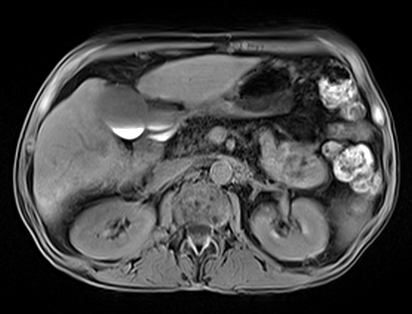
Hepatic MRI, transverse image.
Unenhanced T1 fat-sat.
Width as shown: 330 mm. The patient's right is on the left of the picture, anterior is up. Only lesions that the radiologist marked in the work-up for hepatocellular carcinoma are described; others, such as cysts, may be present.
FINDINGS: This image shows a 1.5 cm segment 5 lesion. It is hypointense on pre-contrast T1.
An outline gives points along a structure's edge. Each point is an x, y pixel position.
Outline of the lesion: 98,141 106,141 108,143 109,151 105,156 98,156 96,153 96,143.